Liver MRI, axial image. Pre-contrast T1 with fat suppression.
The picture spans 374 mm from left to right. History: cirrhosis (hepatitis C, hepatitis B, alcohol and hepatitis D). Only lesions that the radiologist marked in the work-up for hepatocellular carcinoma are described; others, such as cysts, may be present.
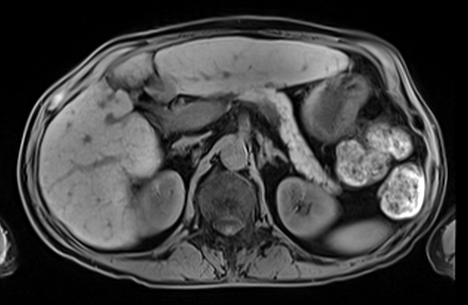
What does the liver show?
There is a 26 mm nodule in segment 3. It has low signal on pre-contrast T1.
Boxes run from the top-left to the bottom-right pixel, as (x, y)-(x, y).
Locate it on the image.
Bounding box of the nodule: (145, 78)-(177, 108).
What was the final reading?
With all sequences, the radiologist's category is LI-RADS LR-5. Tissue diagnosis: poorly differentiated HCC.